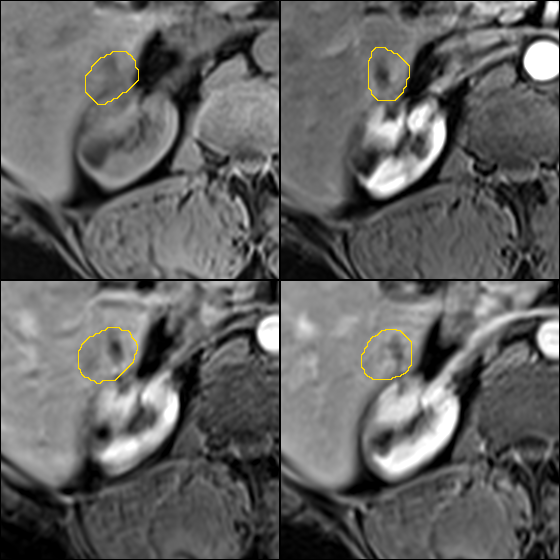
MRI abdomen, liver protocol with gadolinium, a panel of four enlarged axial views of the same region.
Top row, left to right: pre-contrast T1; arterial phase. Bottom row: portal venous phase; delayed phase.
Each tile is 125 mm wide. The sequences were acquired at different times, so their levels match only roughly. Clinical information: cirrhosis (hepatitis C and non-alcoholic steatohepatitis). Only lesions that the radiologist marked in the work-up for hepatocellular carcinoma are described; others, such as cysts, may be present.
Description: A 30 mm segment 7 lesion is seen. It is hypointense on pre-contrast T1. It is darker than the liver in the arterial phase. It shows washout in the portal venous phase. It is darker than the liver in the delayed phase (washout). The radiologist also recorded arterial phase hyperenhancement, which is hard to see on these views.
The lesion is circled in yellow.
Conclusion: Lesion of 30 mm in segment 7. Major LI-RADS features recorded: arterial phase hyperenhancement and washout. Also recorded: fat in the lesion. LR-5 (definitely HCC). Biopsy: well differentiated hepatocellular carcinoma.